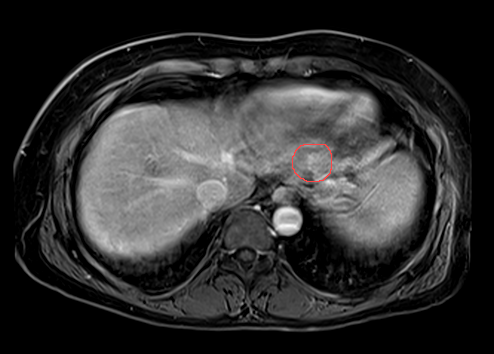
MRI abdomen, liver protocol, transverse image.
Fat-suppressed T1, delayed phase.
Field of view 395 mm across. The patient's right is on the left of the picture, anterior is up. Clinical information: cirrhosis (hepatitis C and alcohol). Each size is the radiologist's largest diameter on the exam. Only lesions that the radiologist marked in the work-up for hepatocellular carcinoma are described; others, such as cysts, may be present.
{"findings": "There is a 3.7 cm lesion in segment II. It is about isointense to the liver in the delayed phase and has no enhancing capsule. Washout in the delayed phase was recorded for this lesion and is subtle at most on this image.",
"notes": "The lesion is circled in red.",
"impression": "With all sequences, the radiologist's category is LR-5, definitely HCC. HCC by imaging criteria."}